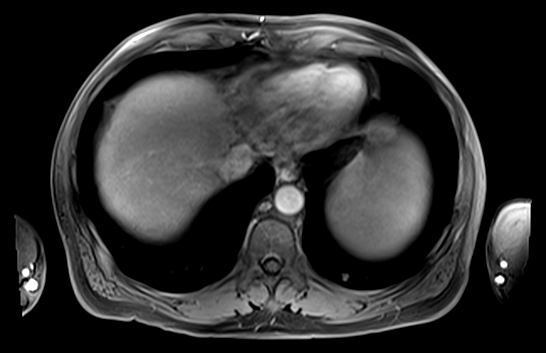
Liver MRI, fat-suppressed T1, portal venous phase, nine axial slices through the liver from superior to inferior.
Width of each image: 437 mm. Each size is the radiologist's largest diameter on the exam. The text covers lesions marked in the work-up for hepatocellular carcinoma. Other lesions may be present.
(1/9)
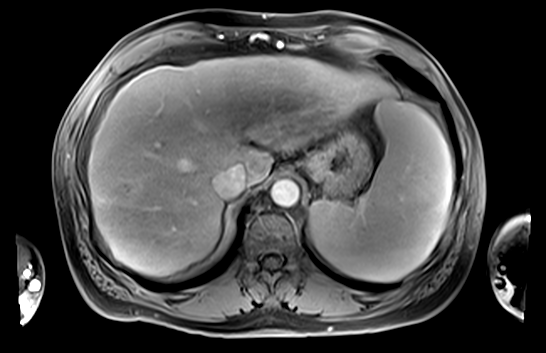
(2/9) An 18 mm segment 7 lesion is about isointense to the liver in the portal venous phase. A 12 mm segment 4 lesion is partly darker than the liver in the portal venous phase (subtle washout).
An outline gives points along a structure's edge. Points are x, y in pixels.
Outline of the 18 mm lesion in segment 7: 130,180 137,180 142,184 142,192 140,194 125,194 123,192 123,183. The outline of the lesion in segment 4 runs through 182,103 188,104 189,109 187,110 183,108 181,105.
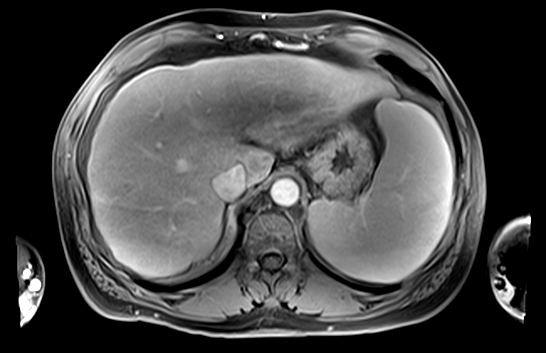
(3/9) The 18 mm lesion in segment 7 is seen again. Outline of the 18 mm lesion in segment 7: 126,182 137,182 140,185 140,190 133,194 126,194 123,191 123,185. The lesion in segment 4 is seen again. Outline of the lesion in segment 4: 183,101 190,104 191,106 189,110 181,109 180,104.
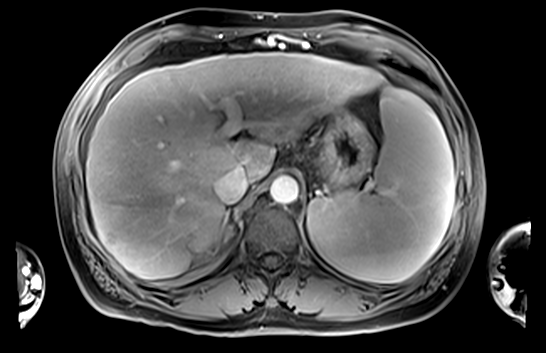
(4/9) A lesion of 13 mm in segment 7 has nearly the same signal as the liver in the portal venous phase and has an enhancing capsule. Outline of the 13 mm lesion in segment 7: 108,232 117,234 118,239 115,244 109,244 106,242 106,235.
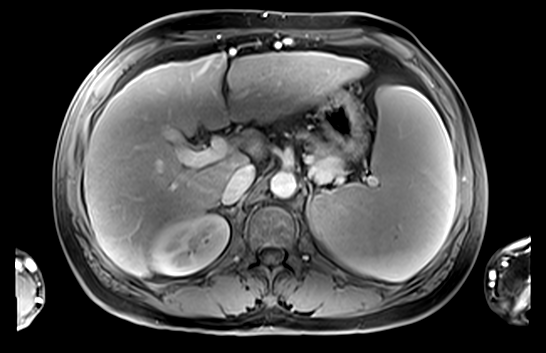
(5/9)
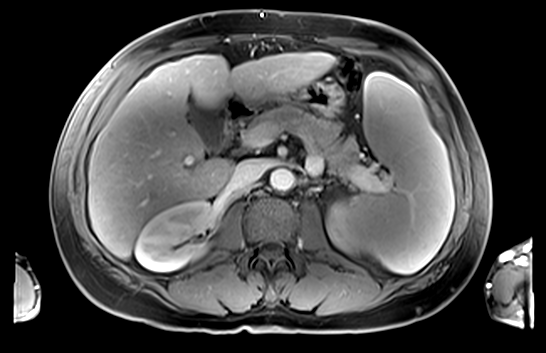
(6/9)
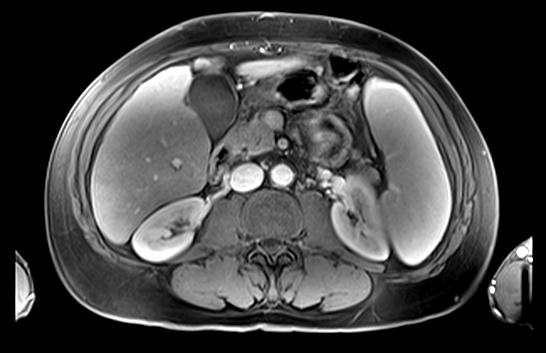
(7/9)
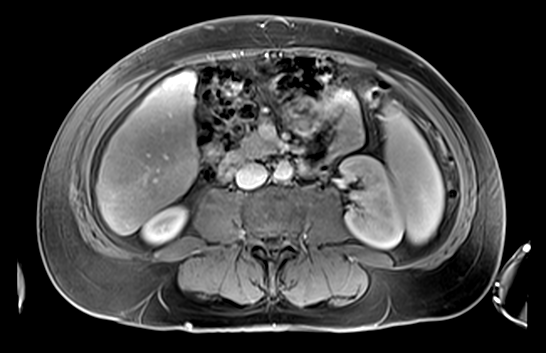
(8/9)
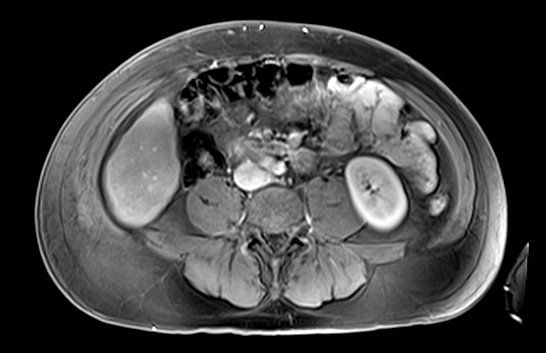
(9/9)
- Impression: Marked on the whole exam (three): lesion of 13 mm in segment 7, LR-5, HCC by imaging; 12 mm segment 4 lesion, LR-5, HCC by imaging; lesion of 18 mm in segment 7, LR-5, HCC by imaging. Recorded pattern: multiple tumors; Barcelona criteria: early stage. Known cirrhosis. The radiologist recorded moderate cirrhotic distortion and a nodular contour.